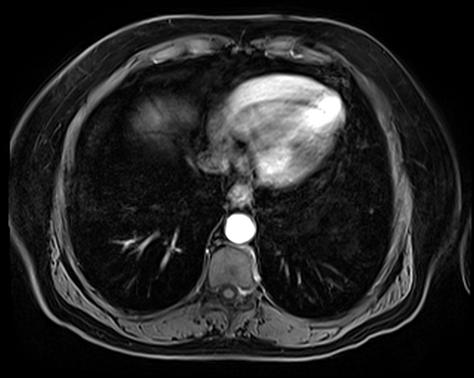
MRI abdomen, liver protocol, axial image.
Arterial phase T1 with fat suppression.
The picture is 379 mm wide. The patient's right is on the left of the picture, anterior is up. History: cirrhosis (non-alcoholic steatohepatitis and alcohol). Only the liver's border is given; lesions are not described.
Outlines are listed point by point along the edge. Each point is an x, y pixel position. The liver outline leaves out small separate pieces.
Liver outline: 155,101 183,104 191,109 193,117 189,123 184,125 181,123 178,125 170,125 155,137 144,134 136,128 136,117 142,108.